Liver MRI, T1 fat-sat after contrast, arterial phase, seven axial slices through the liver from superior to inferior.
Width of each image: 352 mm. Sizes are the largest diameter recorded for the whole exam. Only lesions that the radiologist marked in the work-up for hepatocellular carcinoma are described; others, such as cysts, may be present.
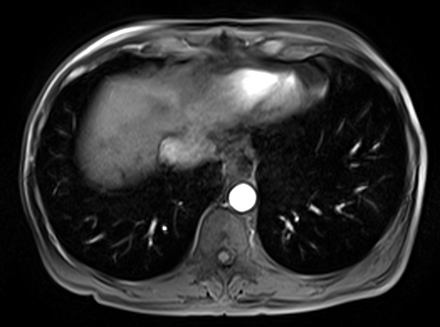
Image 1 of 7
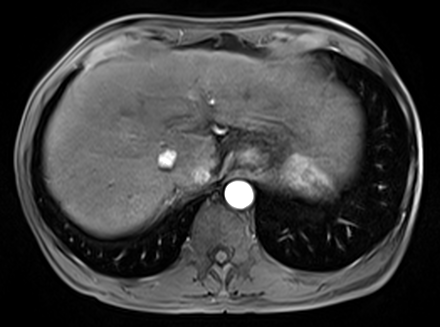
Image 2 of 7: A 17 mm lesion in segment 1 shows arterial phase hyperenhancement.
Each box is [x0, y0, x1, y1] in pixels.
Position of the lesion in segment 1: [191, 166, 209, 183].
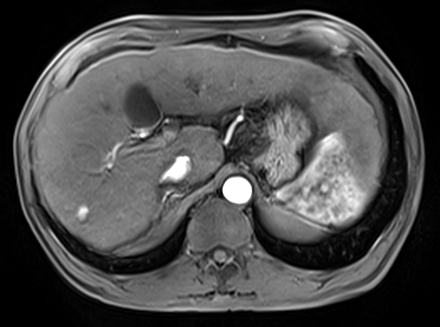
Image 3 of 7: A 15 mm lesion in segment 7 shows arterial phase hyperenhancement. The lesion in segment 7 lies within [76, 205, 88, 220].
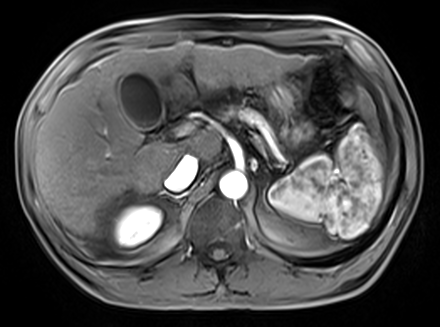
Image 4 of 7
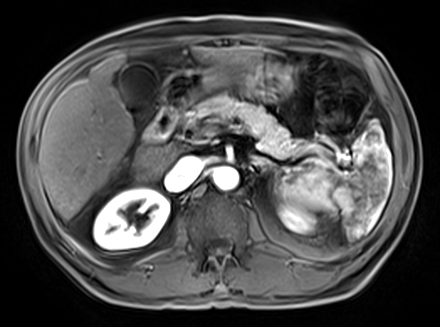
Image 5 of 7
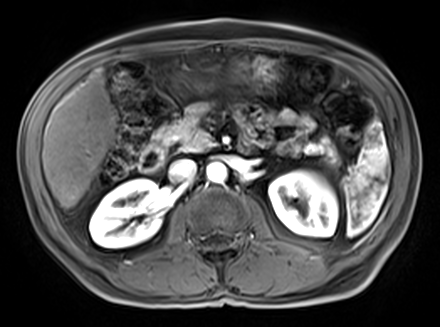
Image 6 of 7
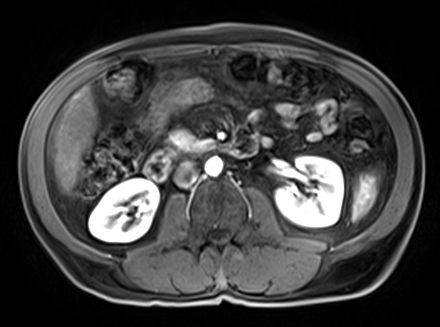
Image 7 of 7
- Impression: Marked on the whole exam (two): 17 mm segment 1 lesion, LR-5, HCC by imaging; 15 mm segment 7 lesion, LR-5, HCC by imaging. Recorded pattern: multiple tumors; Barcelona criteria: early stage. The liver is cirrhotic. Background liver as recorded for the exam: moderate cirrhotic distortion, a nodular contour and varices as a sign of portal hypertension.